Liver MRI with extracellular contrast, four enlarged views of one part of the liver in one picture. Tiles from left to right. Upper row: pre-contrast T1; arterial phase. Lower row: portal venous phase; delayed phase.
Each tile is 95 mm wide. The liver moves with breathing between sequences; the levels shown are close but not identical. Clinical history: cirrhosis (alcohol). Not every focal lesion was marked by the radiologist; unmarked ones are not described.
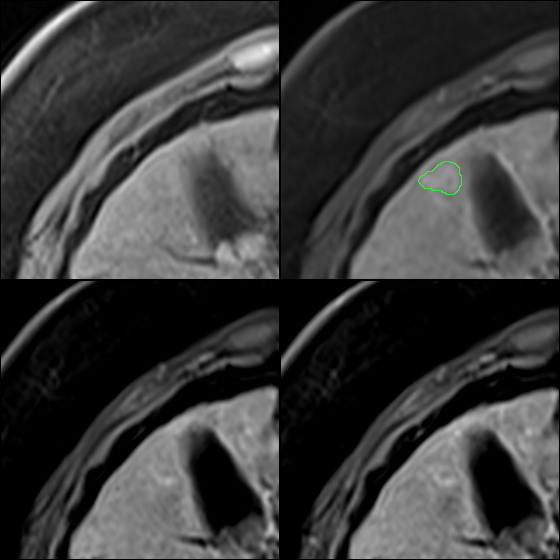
There is a 1.3 cm segment 5 nodule. It shows arterial phase hyperenhancement. It is not visible on pre-contrast T1, in the portal venous phase or in the delayed phase.
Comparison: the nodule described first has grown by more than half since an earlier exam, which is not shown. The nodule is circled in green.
Major features: arterial phase hyperenhancement and threshold growth. LR-4 (probably HCC). The major features alone would give LR-5; the radiologist chose one step lower. Tissue diagnosis: well differentiated HCC.